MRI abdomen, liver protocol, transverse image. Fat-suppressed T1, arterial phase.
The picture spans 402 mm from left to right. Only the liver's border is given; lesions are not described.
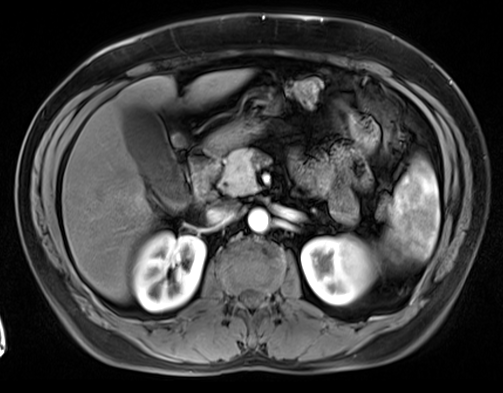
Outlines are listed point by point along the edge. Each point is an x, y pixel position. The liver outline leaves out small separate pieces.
Liver outline: (235, 71) (253, 72) (233, 90) (222, 96) (209, 99) (196, 105) (181, 109) (173, 109) (162, 104) (147, 105) (131, 99) (122, 106) (120, 112) (122, 141) (126, 155) (143, 183) (144, 200) (153, 216) (153, 221) (152, 225) (135, 239) (127, 254) (125, 262) (126, 298) (116, 299) (113, 296) (106, 294) (84, 272) (71, 247) (69, 232) (65, 226) (65, 178) (73, 157) (73, 152) (80, 137) (94, 115) (102, 107) (111, 103) (129, 88) (145, 80) (167, 77) (171, 82) (171, 94) (177, 98) (187, 99) (192, 87) (199, 79) (216, 73) (231, 73).